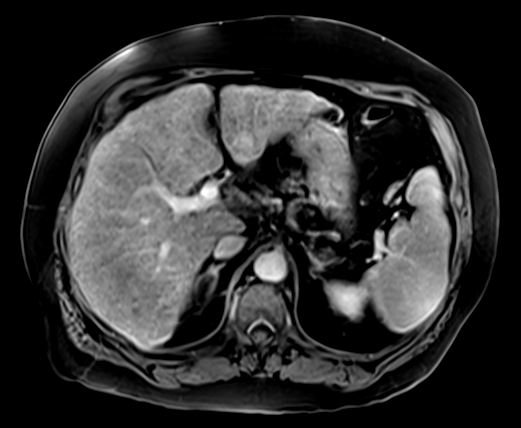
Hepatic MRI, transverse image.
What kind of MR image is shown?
Delayed phase T1 with fat suppression.
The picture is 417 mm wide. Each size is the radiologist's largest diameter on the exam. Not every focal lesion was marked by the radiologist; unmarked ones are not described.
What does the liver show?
A 14 mm segment V lesion is seen. It has nearly the same signal as the liver in the delayed phase. This slice passes off its center. An enhancing capsule in the delayed phase was recorded for this lesion. Washout in the delayed phase was recorded for this lesion and is subtle at most on this image. A 25 mm lesion in segment III is seen. It is brighter than the liver in the delayed phase. The radiologist also recorded an enhancing capsule in the delayed phase. Washout in the delayed phase was recorded for this lesion but is not obvious on this image.
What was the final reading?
Whole exam. The lesion in segment V: LR-5, HCC by imaging. The lesion in segment III: LR-5, HCC by imaging.